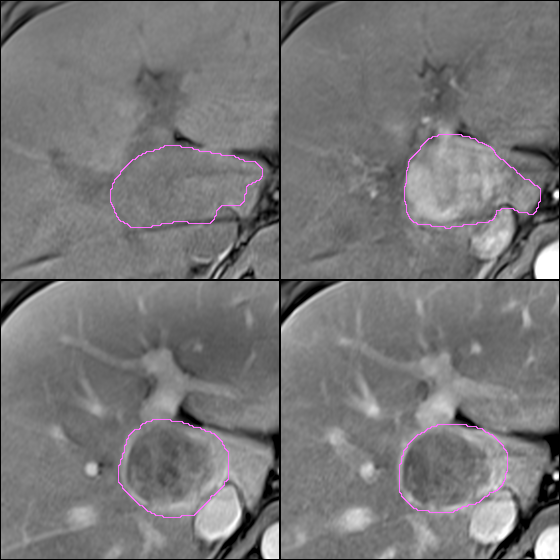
Hepatic MRI with gadolinium, a panel of four enlarged axial views of the same region.
Top row, left to right: pre-contrast T1; arterial phase. Bottom row: portal venous phase; delayed phase.
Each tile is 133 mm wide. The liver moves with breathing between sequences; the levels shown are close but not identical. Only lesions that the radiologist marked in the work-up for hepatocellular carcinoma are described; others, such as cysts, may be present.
A 70 mm segment 1 mass is seen. It is about isointense to the liver on pre-contrast T1. It is hyperenhancing in the arterial phase. It washes out in the portal venous phase and has an enhancing capsule. It washes out in the delayed phase.
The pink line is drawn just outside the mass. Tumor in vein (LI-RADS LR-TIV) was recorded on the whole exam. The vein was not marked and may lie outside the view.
Further features on the exam: mosaic architecture. Recorded diagnosis: HCC.